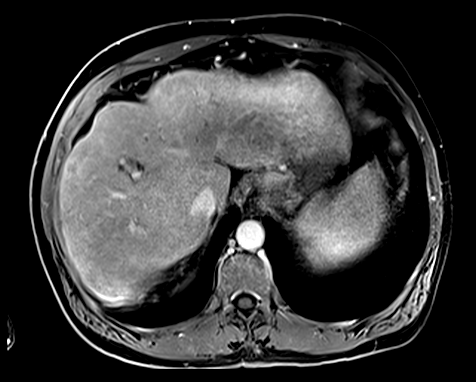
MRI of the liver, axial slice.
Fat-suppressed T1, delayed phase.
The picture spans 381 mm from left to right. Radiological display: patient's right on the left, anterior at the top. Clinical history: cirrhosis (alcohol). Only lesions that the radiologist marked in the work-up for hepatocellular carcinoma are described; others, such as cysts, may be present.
There is a lesion of 15 mm in segment 8. It has nearly the same signal as the liver in the delayed phase and has an enhancing capsule. The radiologist also recorded washout in the delayed phase, which is at most subtle on this image.
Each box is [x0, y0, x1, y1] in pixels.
The lesion lies within [67, 158, 77, 175]. With all sequences, the radiologist's category is LI-RADS category LR-5 (definitely HCC). HCC by imaging criteria.